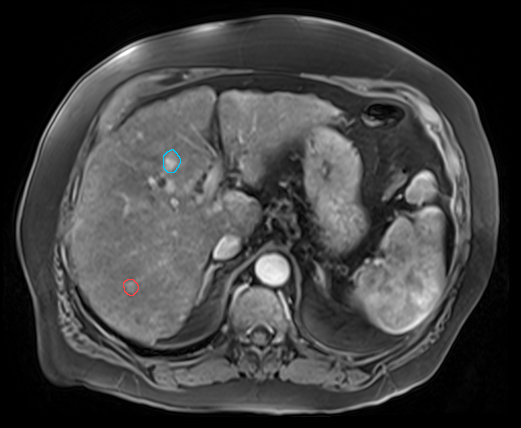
Liver MRI, transverse image.
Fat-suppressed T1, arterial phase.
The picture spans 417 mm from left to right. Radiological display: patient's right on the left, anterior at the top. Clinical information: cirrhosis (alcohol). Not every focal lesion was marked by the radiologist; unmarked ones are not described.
Reading: An 11 mm nodule in segment 7 is seen. It is hyperenhancing in the arterial phase. A 15 mm nodule in segment 4 is seen. It is hyperenhancing in the arterial phase.
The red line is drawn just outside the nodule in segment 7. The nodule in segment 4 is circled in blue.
IMPRESSION: Whole exam. The nodule in segment 7: LR-3, presumed dysplastic nodule. The nodule in segment 4: LR-4, presumed dysplastic nodule.